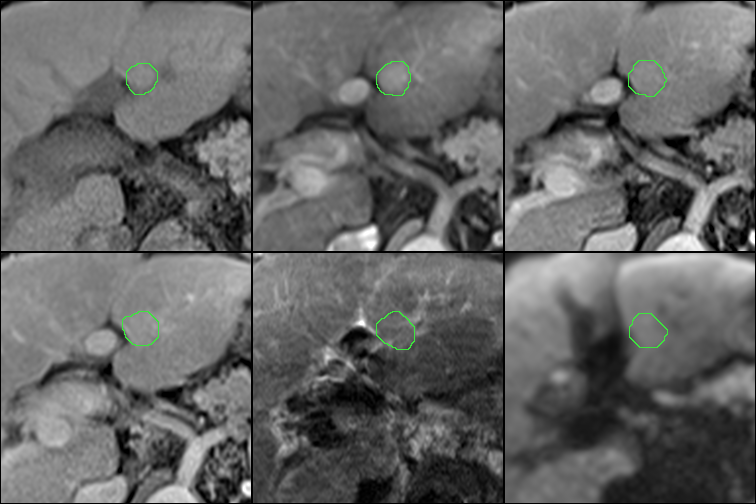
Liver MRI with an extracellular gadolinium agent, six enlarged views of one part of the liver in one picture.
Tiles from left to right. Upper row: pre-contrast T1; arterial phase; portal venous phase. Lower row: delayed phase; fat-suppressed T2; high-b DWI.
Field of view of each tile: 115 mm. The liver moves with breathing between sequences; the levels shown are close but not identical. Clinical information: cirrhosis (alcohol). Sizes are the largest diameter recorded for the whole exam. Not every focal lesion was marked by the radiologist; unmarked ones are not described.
Findings: A 16 mm segment III lesion is seen. It has nearly the same signal as the liver on pre-contrast T1. It shows arterial phase hyperenhancement. It shows no washout in the portal venous phase and shows no capsule. It does not wash out in the delayed phase. It is mildly hyperintense on T2. It is mildly hyperintense on high b-value diffusion.
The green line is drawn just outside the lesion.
Impression: 16 mm lesion in segment III. Major features: arterial phase hyperenhancement. LR-4, probably HCC. The major features alone give LR-3; ancillary features allow a step up to LR-4. Biopsy: moderately differentiated hepatocellular carcinoma.